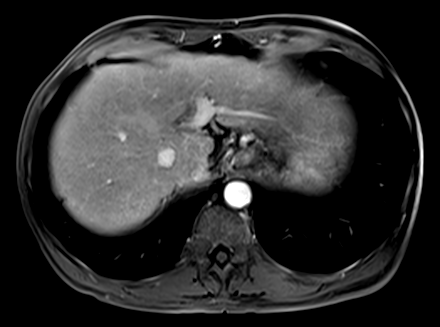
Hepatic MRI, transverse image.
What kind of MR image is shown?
Fat-suppressed T1, portal venous phase.
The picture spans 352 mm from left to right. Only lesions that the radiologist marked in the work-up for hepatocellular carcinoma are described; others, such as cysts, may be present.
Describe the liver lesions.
There is a 1.7 cm nodule in segment 1. It remains hyperintense to the liver in the portal venous phase without washout.
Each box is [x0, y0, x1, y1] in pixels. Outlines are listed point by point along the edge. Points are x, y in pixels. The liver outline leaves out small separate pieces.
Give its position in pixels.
Bounding box of the nodule: [193, 168, 207, 182].
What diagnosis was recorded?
On the whole exam it was read as LR-5 (definitely HCC). HCC by imaging criteria.
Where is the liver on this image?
The liver's border passes through 185,55 247,55 259,60 278,62 296,77 319,82 329,92 338,97 347,110 348,153 345,163 336,170 329,168 298,135 271,135 256,130 225,131 216,136 209,181 192,192 175,199 170,204 167,212 152,227 131,234 116,234 92,226 81,217 75,206 59,187 52,163 52,145 55,132 64,116 72,94 77,86 103,62 166,59.